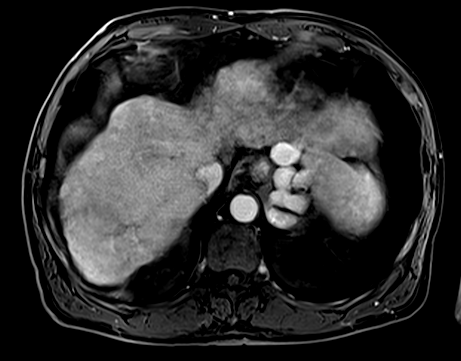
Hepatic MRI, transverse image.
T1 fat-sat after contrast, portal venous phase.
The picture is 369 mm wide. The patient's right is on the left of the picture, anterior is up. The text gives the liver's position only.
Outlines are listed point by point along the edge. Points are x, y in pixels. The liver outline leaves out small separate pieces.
The outline of the liver runs through 239,63 252,63 267,69 272,79 270,94 280,110 288,98 304,111 322,111 328,103 350,103 366,109 374,129 371,156 338,154 334,151 318,153 305,146 297,148 285,139 258,147 233,141 227,160 221,153 215,153 212,160 200,163 192,170 192,175 205,185 203,198 190,209 166,242 154,249 149,257 138,263 121,280 98,282 89,279 74,257 66,231 68,210 64,192 72,171 106,134 120,106 136,99 153,99 186,111 199,109 203,98 215,90 219,76.